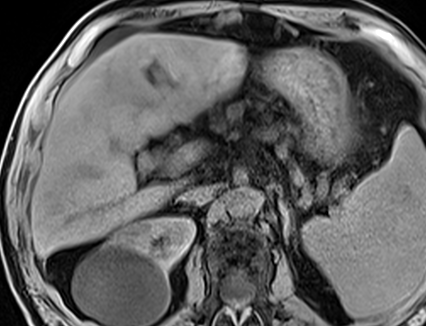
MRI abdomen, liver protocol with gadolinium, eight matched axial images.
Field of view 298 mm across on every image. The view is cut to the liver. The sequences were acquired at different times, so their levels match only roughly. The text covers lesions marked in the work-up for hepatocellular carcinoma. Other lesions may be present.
1. Fat-suppressed T1 before contrast.
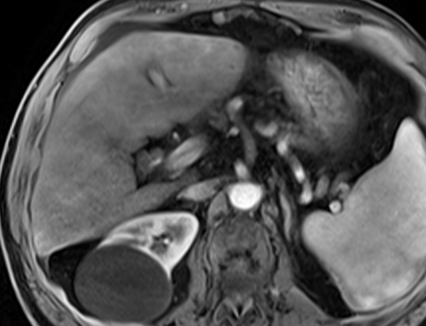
2. Arterial phase T1 with fat suppression.
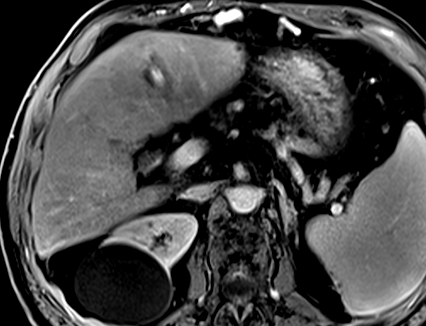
3. Fat-suppressed T1, portal venous phase.
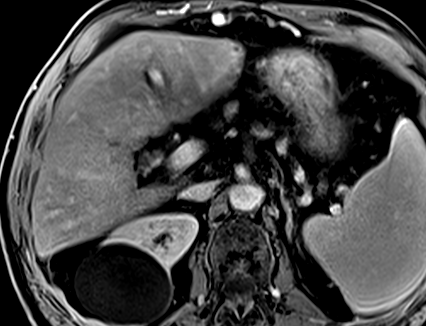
4. Delayed phase T1 with fat suppression.
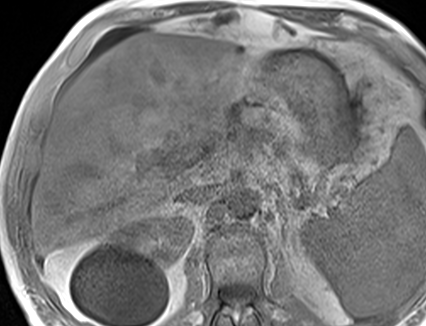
5. T1 in-phase.
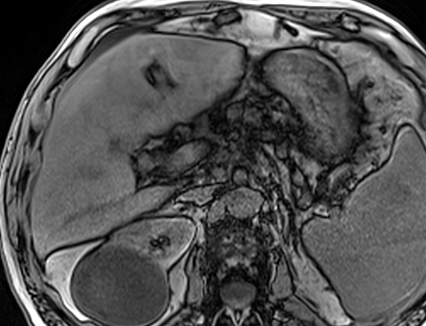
6. T1 out-of-phase.
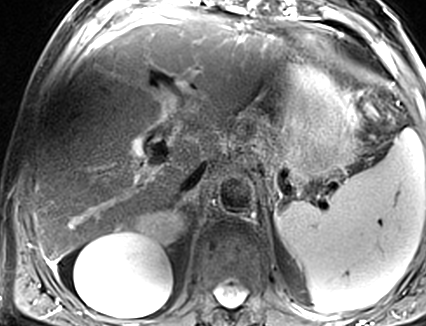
7. T2 with fat suppression.
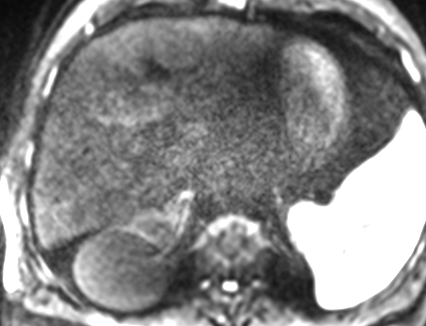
8. Diffusion-weighted, high b-value (b = 800).
Impression: No hepatocellular carcinoma was diagnosed in this patient. The liver is cirrhotic.